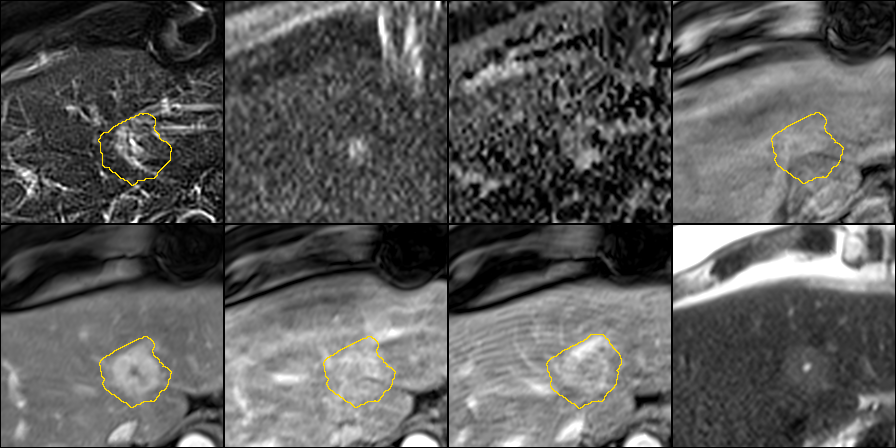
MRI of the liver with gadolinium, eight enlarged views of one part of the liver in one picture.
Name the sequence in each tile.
Tiles from left to right. Upper row: fat-suppressed T2; high-b DWI; ADC map; pre-contrast T1. Lower row: arterial phase; portal venous phase; delayed phase; T2 HASTE.
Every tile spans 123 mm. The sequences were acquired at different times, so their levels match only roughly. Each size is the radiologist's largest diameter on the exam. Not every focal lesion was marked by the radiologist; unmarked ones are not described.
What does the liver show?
There is a lesion in segments II and IV. It is mildly hyperintense on T2. It is mildly hyperintense on pre-contrast T1. It shows arterial phase hyperenhancement. It is brighter than the liver in the portal venous phase. It is brighter than the liver in the delayed phase. An enhancing capsule was recorded for this lesion. Washout was recorded for this lesion but is not obvious on these views.
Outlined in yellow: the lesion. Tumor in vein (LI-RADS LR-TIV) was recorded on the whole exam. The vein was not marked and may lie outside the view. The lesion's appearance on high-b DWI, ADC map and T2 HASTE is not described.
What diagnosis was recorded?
Lesion in segments II and IV. Biopsy showed well differentiated hepatocellular carcinoma.